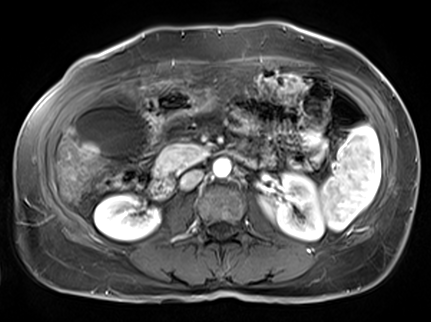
MRI of the liver, axial slice.
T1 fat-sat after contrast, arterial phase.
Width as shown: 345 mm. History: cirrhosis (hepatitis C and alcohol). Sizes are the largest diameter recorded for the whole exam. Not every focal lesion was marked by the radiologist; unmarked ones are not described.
There is a 21 mm nodule in segment VI. It can be seen in the arterial phase. This slice passes off its center. An 18 mm segment VI nodule is seen. It is visible in the arterial phase. Whole exam. The 21 mm nodule in segment VI: LR-5, HCC by imaging. The 18 mm nodule in segment VI: LR-5, HCC by imaging.